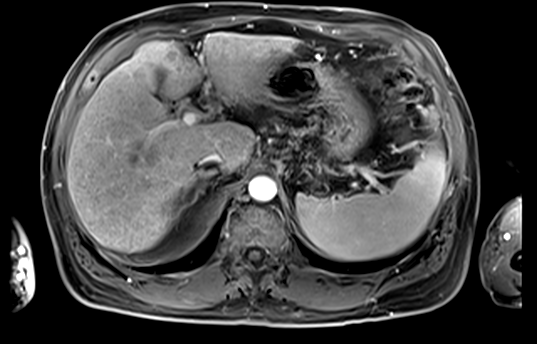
Liver MRI, transverse image.
T1 fat-sat after contrast, delayed phase.
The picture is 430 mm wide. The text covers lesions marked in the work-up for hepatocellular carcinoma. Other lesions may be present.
- Findings: This image shows a 34 mm observation in segment V. It shows washout in the delayed phase. The radiologist also recorded an enhancing capsule in the delayed phase.